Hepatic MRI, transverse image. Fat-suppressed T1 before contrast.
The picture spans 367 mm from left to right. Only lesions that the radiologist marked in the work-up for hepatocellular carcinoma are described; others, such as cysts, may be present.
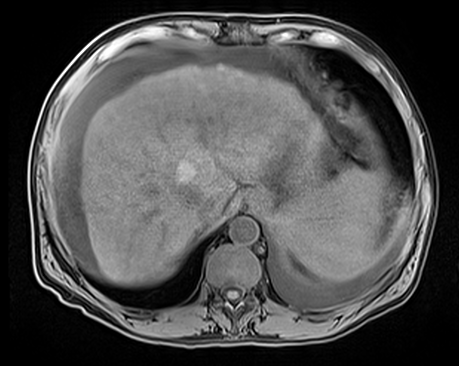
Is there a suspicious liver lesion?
There is a 24 mm segment 8 nodule. It is brighter than the liver on pre-contrast T1. This image shows a nodule of 28 mm in segment 8. It is hypointense on pre-contrast T1.
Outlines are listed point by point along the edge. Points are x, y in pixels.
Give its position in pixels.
The outline of the 24 mm nodule in segment 8 runs through (181, 160) (188, 160) (192, 162) (196, 166) (196, 173) (191, 180) (181, 181) (178, 183) (176, 181) (176, 169) (179, 166) (179, 162). Outline of the 28 mm nodule in segment 8: (191, 182) (194, 182) (203, 190) (203, 201) (194, 208) (189, 207) (182, 200) (179, 194) (179, 187) (181, 185) (187, 185).
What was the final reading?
Whole exam. The 24 mm nodule in segment 8: LR-5, biopsy-proven HCC. The 28 mm nodule in segment 8: LR-5, biopsy-proven HCC.